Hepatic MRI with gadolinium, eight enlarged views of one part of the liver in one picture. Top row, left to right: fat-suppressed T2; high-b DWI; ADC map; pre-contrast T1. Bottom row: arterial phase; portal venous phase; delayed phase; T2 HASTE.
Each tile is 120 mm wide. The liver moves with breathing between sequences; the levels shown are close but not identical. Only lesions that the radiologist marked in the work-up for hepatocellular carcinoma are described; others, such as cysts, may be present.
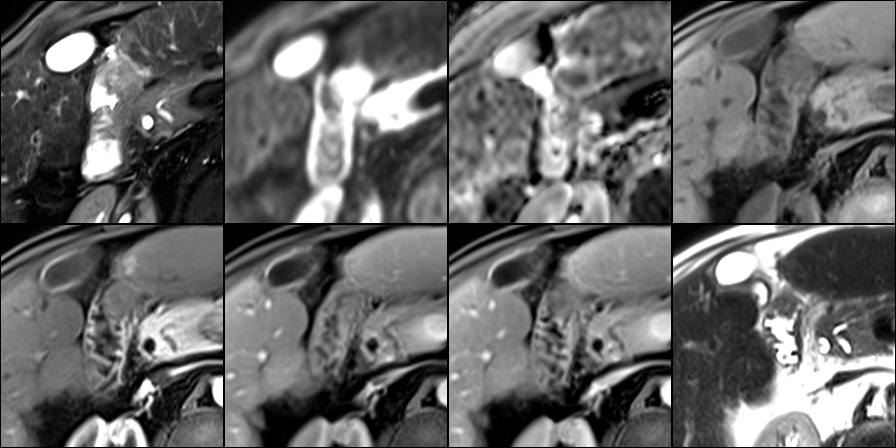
- Findings: A lesion of 2.6 cm in segment 3 is seen. It has high signal on T2. It is hypointense on pre-contrast T1. It enhances slightly more than the liver in the arterial phase. It washes out in the portal venous phase. It is darker than the liver in the delayed phase (washout). An enhancing capsule was recorded for this lesion. These views pass off its widest part.
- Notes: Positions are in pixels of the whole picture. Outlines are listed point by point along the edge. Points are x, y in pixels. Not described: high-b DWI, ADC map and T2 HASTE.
- Position: On the delayed phase tile, the outline of the 26 mm lesion in segment 3 runs through 563,280 576,280 585,285 583,305 579,313 573,317 563,317 549,303 551,289.
- Impression: 2.6 cm segment 3 lesion. Major features: arterial phase hyperenhancement, washout and an enhancing capsule. LR-5, definitely HCC. Tissue diagnosis: poorly differentiated HCC. Another marked finding is a 1.2 cm lesion in segment 3 (LR-4, presumed dysplastic nodule).